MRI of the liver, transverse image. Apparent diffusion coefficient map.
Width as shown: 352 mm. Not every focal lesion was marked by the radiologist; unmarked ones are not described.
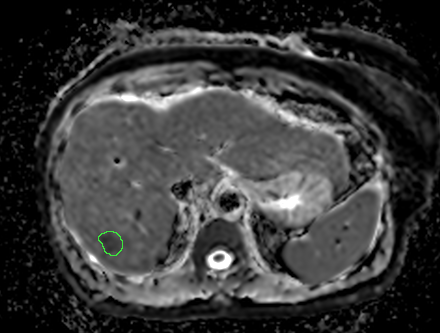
There is a 30 mm observation in segment VII. It has a lower ADC than the liver. It is cut away from its widest part here.
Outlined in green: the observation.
Reading of the full exam: LR-5 (definitely HCC). HCC by imaging criteria.